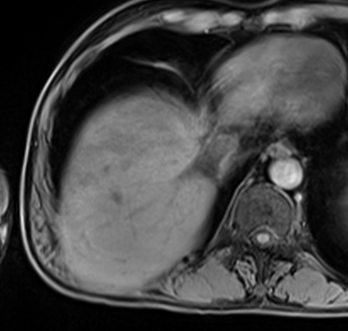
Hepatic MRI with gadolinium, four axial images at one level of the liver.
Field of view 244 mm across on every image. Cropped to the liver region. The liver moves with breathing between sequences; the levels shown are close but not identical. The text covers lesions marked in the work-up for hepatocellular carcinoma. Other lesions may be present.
1. Fat-suppressed T1 before contrast.
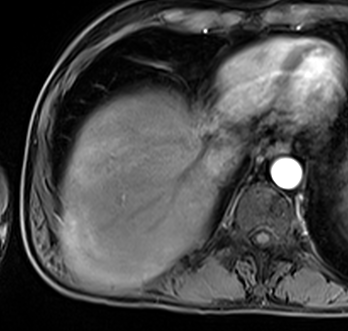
2. Arterial phase T1 with fat suppression.
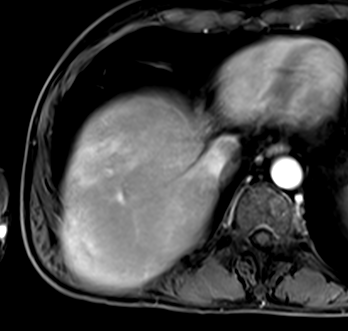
3. Portal venous phase T1 with fat suppression.
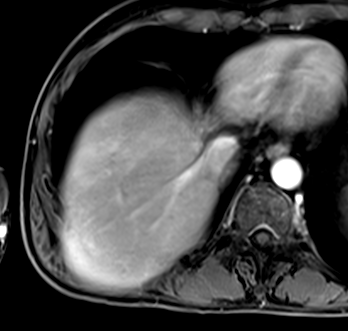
4. Delayed phase T1 with fat suppression.
Impression: This patient had no HCC. Background: cirrhosis.